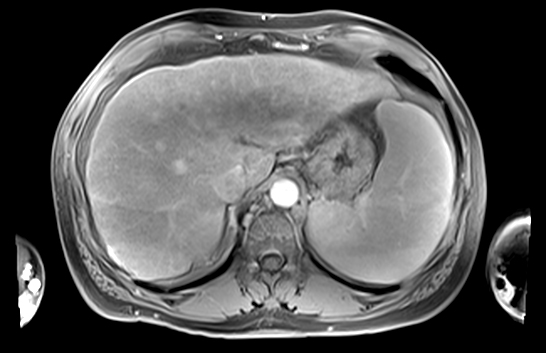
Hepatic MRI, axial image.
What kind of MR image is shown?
Fat-suppressed T1, delayed phase.
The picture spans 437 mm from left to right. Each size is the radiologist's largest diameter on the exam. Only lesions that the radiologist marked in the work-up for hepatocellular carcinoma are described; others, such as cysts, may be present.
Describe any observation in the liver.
There is an observation of 13 mm in segment 7. It has nearly the same signal as the liver in the delayed phase and has an enhancing capsule. This slice passes off its center. The radiologist also recorded washout in the delayed phase, which is at most subtle on this image. An 18 mm observation in segment 7 is seen. It shows subtle washout in the delayed phase. This slice passes off its center. The radiologist also recorded an enhancing capsule in the delayed phase. This image shows a 12 mm observation in segment 4. It is darker than the liver in the delayed phase (washout). The radiologist also recorded an enhancing capsule in the delayed phase.
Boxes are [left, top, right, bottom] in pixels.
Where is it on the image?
Position of the 13 mm observation in segment 7: [108, 237, 115, 246]. Bounding box of the 18 mm observation in segment 7: [124, 185, 133, 196]. The observation in segment 4 lies within [176, 101, 189, 113].